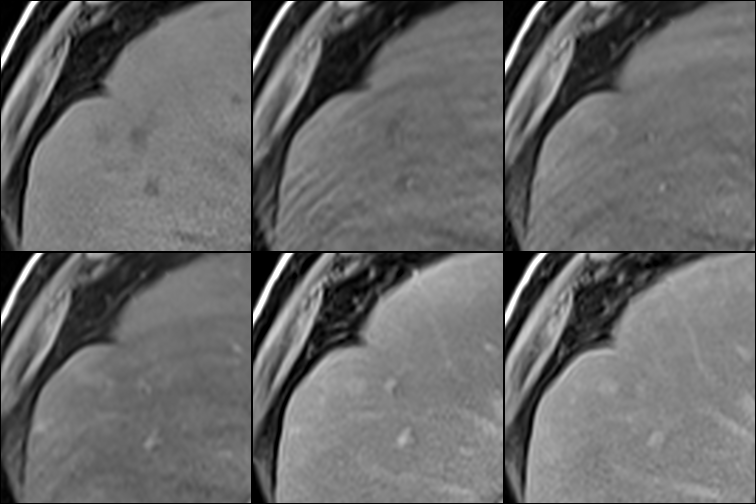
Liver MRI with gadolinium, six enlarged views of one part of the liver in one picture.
Tiles from left to right. Upper row: pre-contrast T1; first of three arterial acquisitions; arterial phase, second of three in one breath-hold. Lower row: third of three arterial acquisitions; portal venous phase; delayed phase.
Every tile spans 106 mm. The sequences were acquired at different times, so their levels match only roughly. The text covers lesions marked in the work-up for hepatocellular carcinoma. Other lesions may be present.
A 1.2 cm segment 8 lesion is seen. It is darker than the liver on pre-contrast T1. It has nearly the same signal as the liver in the arterial phase. It shows no washout in the portal venous phase and shows no capsule. It does not wash out in the delayed phase.
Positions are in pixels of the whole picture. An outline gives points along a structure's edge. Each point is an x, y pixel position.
On the third arterial phase tile, the outline of the lesion runs through (101, 374) (110, 384) (109, 396) (99, 392) (98, 377). On the delayed phase tile, the outline of the lesion runs through (604, 378) (616, 381) (616, 393) (601, 390) (601, 381). LI-RADS category LR-2 (probably benign). Final label: hemangioma.